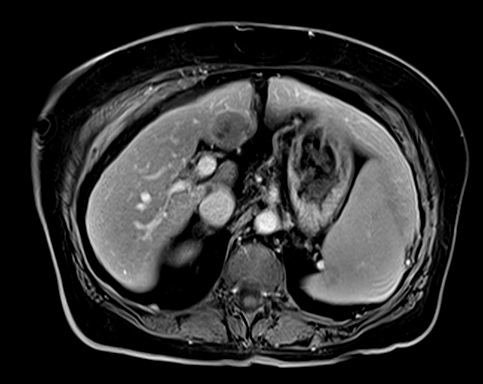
MRI of the liver, axial image.
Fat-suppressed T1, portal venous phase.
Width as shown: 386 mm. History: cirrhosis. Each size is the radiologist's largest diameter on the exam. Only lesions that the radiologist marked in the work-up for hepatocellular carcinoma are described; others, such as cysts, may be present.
Reading: Observation of 44 mm in segment IV. It washes out in the portal venous phase. An enhancing capsule in the portal venous phase was recorded for this lesion.
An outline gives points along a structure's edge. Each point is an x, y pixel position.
Outline of the observation: (224, 111) (236, 111) (238, 113) (245, 114) (252, 124) (251, 132) (234, 146) (221, 146) (215, 141) (210, 133) (210, 125) (216, 117).